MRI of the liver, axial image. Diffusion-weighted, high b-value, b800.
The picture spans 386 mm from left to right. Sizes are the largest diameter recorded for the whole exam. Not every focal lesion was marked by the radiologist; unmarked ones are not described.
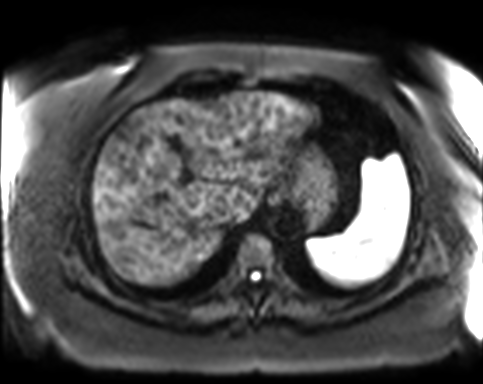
{"impression": "No HCC was found on this exam. Background: cirrhosis."}